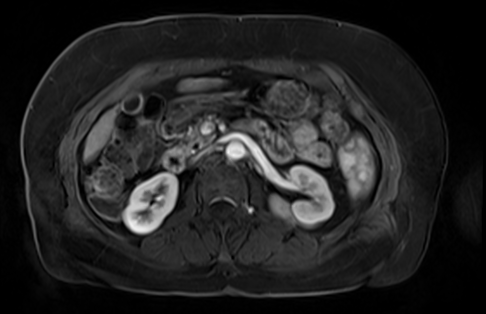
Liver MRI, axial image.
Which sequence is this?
T1 fat-sat after contrast, arterial phase.
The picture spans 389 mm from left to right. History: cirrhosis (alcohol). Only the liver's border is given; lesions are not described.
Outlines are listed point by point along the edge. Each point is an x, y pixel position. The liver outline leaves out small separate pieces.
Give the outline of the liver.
Liver outline: 115,107 117,110 106,139 94,153 86,158 86,146 91,132 104,116. Another part of it: 201,80 220,80 221,82 210,83 189,89 182,87 182,85 187,81.